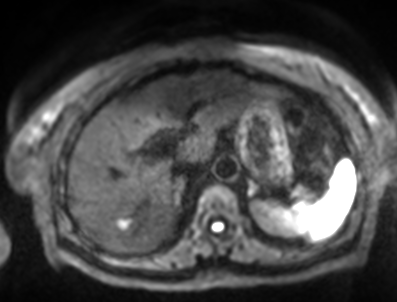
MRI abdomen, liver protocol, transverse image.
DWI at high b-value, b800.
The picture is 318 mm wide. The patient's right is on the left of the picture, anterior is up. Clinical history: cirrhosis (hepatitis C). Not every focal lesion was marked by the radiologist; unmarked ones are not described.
This image shows a 1.4 cm segment 6 lesion. It is brighter than the liver on high b-value diffusion.
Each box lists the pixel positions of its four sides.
Position of the lesion: left=117, top=219, right=131, bottom=230.